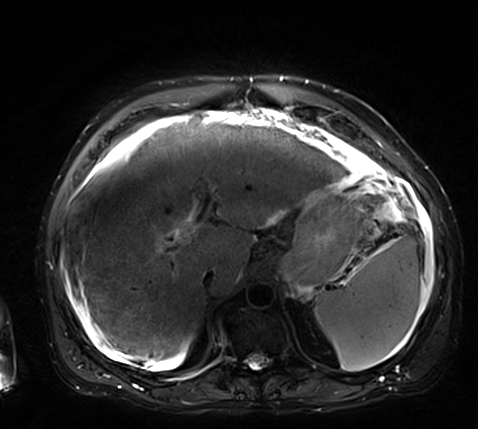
MRI abdomen, liver protocol, transverse image.
Fat-suppressed T2.
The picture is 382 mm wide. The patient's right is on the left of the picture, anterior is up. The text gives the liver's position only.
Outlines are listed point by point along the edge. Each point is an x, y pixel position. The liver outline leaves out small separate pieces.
Liver outline: 189,125 211,125 214,127 240,128 242,130 252,130 259,133 276,134 284,139 289,139 300,144 338,167 339,174 329,177 317,185 301,190 295,196 284,202 272,205 267,210 264,219 261,222 253,222 251,224 241,226 238,232 244,235 246,242 245,249 234,269 230,286 224,290 213,290 211,288 206,289 200,302 200,308 195,321 169,350 160,354 156,352 137,351 129,349 119,343 96,313 85,281 85,255 95,234 98,219 106,208 110,197 116,190 126,172 132,166 142,148 157,133 163,130.